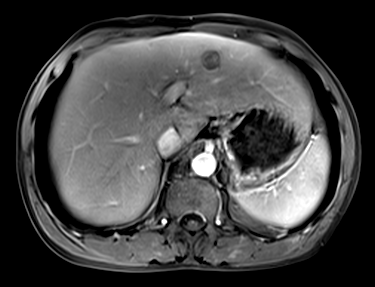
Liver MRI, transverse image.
Fat-suppressed T1, portal venous phase.
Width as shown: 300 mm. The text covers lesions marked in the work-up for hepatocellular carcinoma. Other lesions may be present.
There is an observation of 18 mm in segment II. It shows washout in the portal venous phase. The radiologist also recorded an enhancing capsule in the portal venous phase.
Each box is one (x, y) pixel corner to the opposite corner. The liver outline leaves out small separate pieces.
Position of the observation: (202, 50) to (220, 68). Reading of the full exam: LR-5 (definitely HCC). Diagnosed as hepatocellular carcinoma on imaging.
The liver lies within (53, 34) to (310, 229).